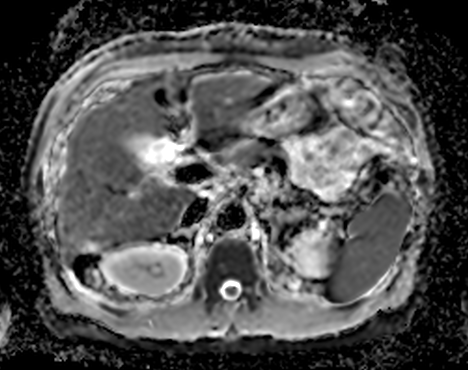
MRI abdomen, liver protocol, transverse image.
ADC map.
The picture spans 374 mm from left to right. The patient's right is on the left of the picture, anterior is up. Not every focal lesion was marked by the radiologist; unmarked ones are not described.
Description: There is a 1.6 cm lesion in segment III. It has a lower ADC than the liver.
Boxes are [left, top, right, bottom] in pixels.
Position of the lesion: [196, 104, 214, 120].
Conclusion: On the whole exam it was read as LI-RADS category LR-4 (probably HCC). Biopsy showed moderately differentiated hepatocellular carcinoma.